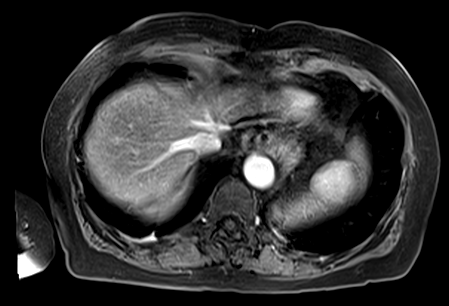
MRI abdomen, liver protocol, axial slice.
Fat-suppressed T1, portal venous phase.
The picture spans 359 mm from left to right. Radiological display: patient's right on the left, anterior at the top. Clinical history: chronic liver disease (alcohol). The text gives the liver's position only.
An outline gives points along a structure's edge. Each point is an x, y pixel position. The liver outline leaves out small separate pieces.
The outline of the liver runs through 137,77 177,77 182,78 191,84 214,90 238,91 240,93 251,93 263,96 235,121 224,126 223,129 226,133 226,143 222,150 212,157 207,154 199,153 190,161 184,172 184,176 175,199 172,200 170,205 160,211 156,209 152,211 143,211 141,209 122,208 114,205 90,181 90,178 87,175 86,127 90,118 101,102 118,85.